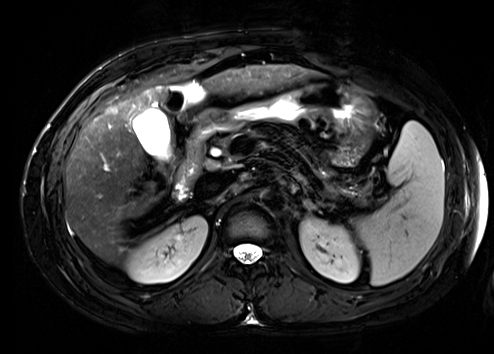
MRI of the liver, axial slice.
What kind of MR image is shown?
Fat-suppressed T2.
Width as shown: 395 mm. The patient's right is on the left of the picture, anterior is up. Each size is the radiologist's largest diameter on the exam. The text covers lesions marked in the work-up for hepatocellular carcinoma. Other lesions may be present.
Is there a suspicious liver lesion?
Lesion of 12 mm in segment 5. It is mildly hyperintense on T2.